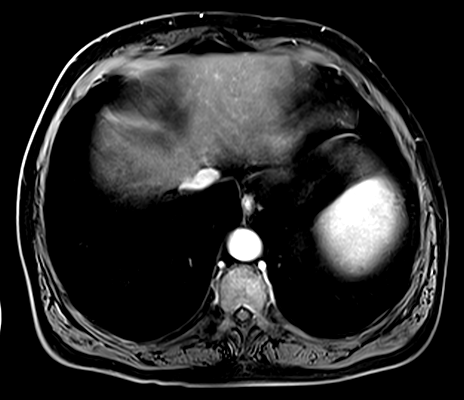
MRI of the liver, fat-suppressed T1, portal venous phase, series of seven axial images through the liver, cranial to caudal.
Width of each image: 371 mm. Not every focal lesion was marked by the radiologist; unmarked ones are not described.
Image 1
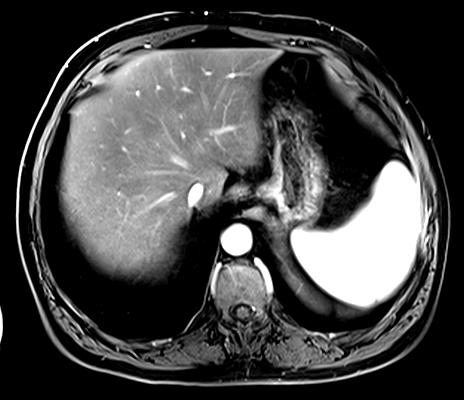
Image 2
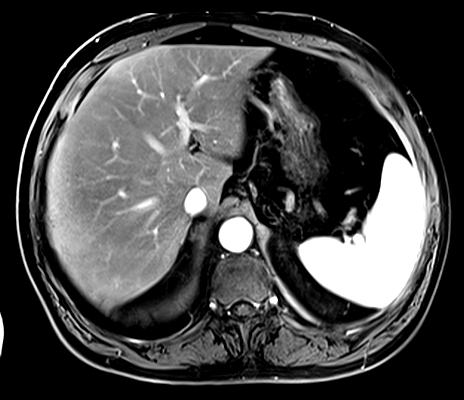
Image 3
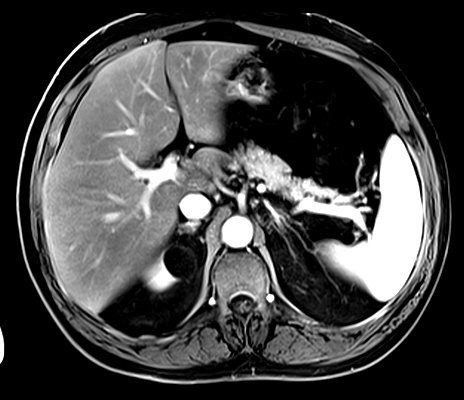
Image 4
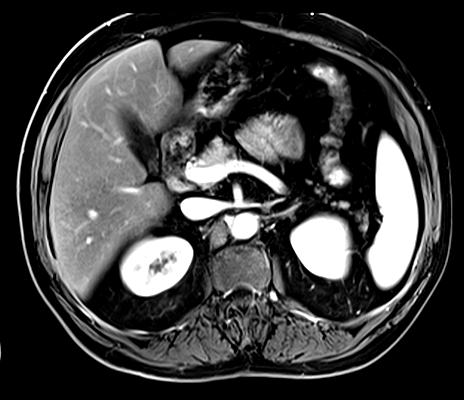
Image 5
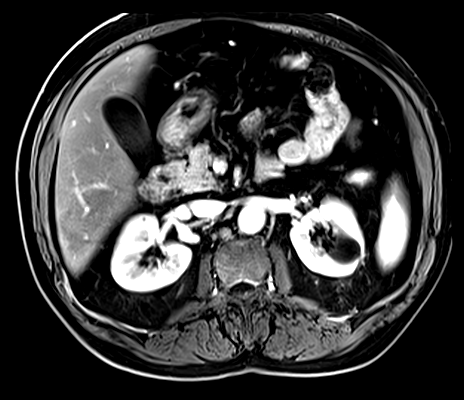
Image 6
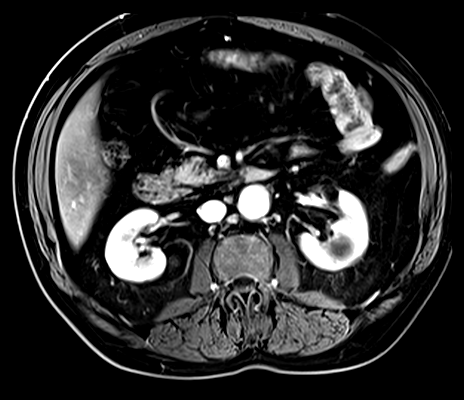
Image 7
Summary: No HCC was found on this exam. Background: cirrhosis.